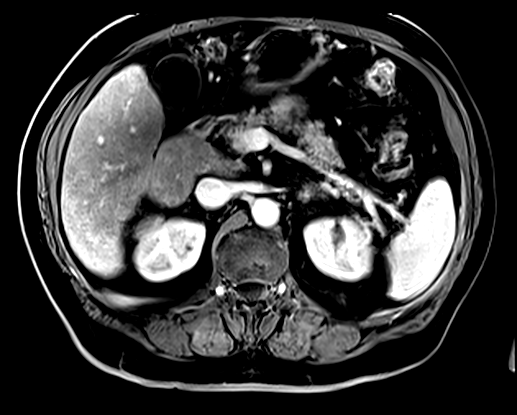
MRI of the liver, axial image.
Fat-suppressed T1, delayed phase.
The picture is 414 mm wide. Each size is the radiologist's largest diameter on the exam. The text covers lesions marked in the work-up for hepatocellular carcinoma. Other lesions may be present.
- Findings: There is an observation of 12 mm in segment VI. It has nearly the same signal as the liver in the delayed phase and shows no capsule. The radiologist also recorded washout in the delayed phase, which is at most subtle on this image.